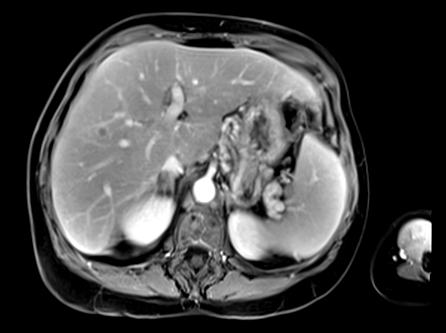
Liver MRI, axial image.
Fat-suppressed T1, delayed phase.
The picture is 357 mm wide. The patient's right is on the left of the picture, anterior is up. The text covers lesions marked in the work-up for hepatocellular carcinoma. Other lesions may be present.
1.2 cm observation in segment 8. It is darker than the liver in the delayed phase. The radiologist also recorded an enhancing capsule in the delayed phase.
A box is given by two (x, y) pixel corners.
Position of the observation: (98, 126)-(107, 136). With all sequences, the radiologist's category is LI-RADS LR-4. Biopsy showed moderately differentiated hepatocellular carcinoma.